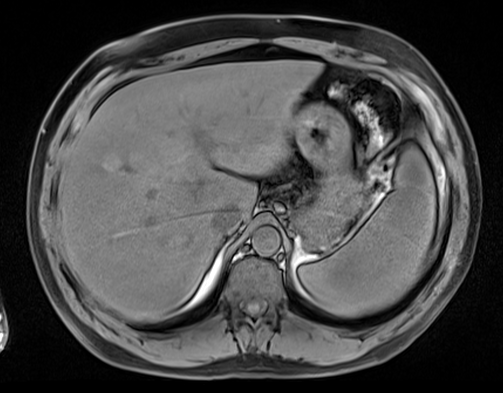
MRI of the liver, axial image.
Pre-contrast T1 with fat suppression.
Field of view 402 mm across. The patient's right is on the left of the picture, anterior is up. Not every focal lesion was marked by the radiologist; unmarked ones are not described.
A 2.2 cm segment 8 lesion is seen. It is slightly brighter than the liver on pre-contrast T1. This image shows a 7.0 cm segment 1 lesion. It is hypointense on pre-contrast T1. This slice passes off its center.
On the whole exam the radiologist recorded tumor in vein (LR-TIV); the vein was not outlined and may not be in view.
Whole exam. The lesion in segment 8: LR-3, biopsy-proven dysplastic nodule. The lesion in segment 1: recorded as HCC.